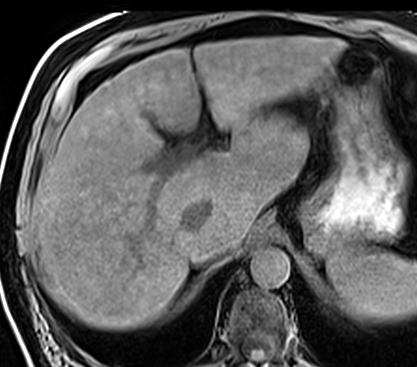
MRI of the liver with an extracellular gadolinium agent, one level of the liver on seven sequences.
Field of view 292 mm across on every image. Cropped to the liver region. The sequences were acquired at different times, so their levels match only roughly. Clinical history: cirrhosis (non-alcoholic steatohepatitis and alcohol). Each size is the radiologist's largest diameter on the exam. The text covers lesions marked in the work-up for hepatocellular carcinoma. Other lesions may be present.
Image 1 of 7: Fat-suppressed T1 before contrast. The lesion of 12 mm in segment 7 is not visible on pre-contrast T1.
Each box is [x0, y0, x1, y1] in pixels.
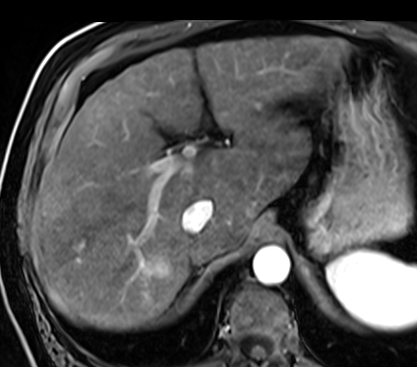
Image 2 of 7: T1 fat-sat after contrast, arterial phase. The 12 mm lesion in segment 7 enhances more than the liver in the arterial phase. Position of the 12 mm lesion in segment 7: [72, 242, 82, 252].
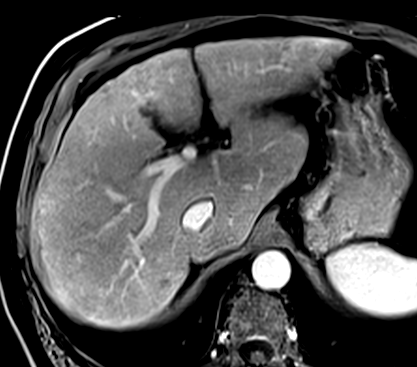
Image 3 of 7: Portal venous phase T1 with fat suppression. The 12 mm lesion in segment 7 has no correlate in the portal venous phase.
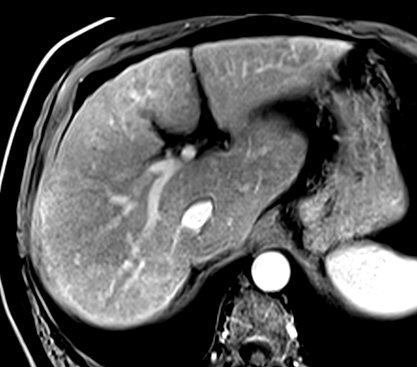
Image 4 of 7: T1 fat-sat after contrast, delayed phase. The 12 mm lesion in segment 7 is not visible in the delayed phase.
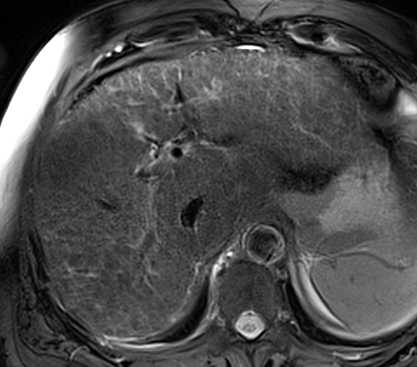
Image 5 of 7: T2 fat-sat. The 12 mm lesion in segment 7 cannot be told from the liver on T2.
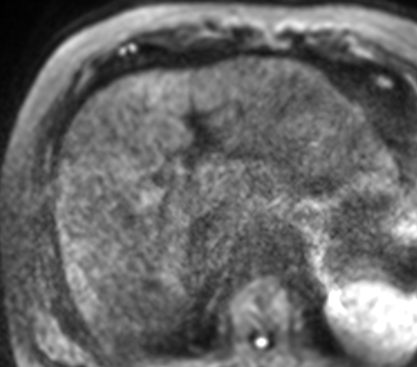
Image 6 of 7: Diffusion-weighted, high b-value (b = 800). The 12 mm lesion in segment 7 has no correlate on high b-value diffusion.
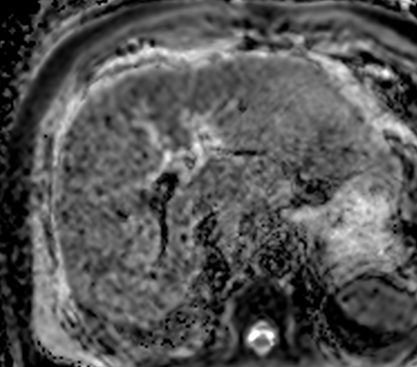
Image 7 of 7: ADC map. The 12 mm lesion in segment 7 has no correlate on the ADC map.
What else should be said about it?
No restricted diffusion is seen. It is small, is seen only after contrast and enhances in the arterial phase without washout, which fits nodule-like arterial phase hyperenhancement (NAPH).
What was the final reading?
12 mm segment 7 lesion. Major LI-RADS features recorded: arterial phase hyperenhancement. LI-RADS LR-3. The radiologist's working diagnosis was a dysplastic nodule. Also in view: a lesion of 28 mm in segment 7 (LR-5, biopsy-proven HCC).